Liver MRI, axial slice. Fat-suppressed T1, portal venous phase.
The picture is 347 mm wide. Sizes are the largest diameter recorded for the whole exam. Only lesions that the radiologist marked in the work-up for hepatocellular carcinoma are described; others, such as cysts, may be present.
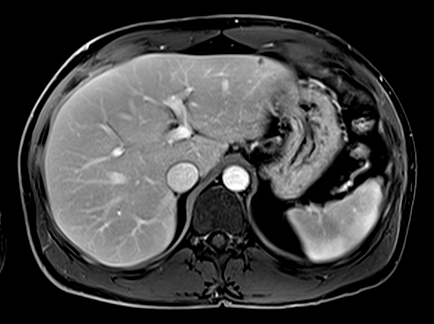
- Impression: No hepatocellular carcinoma was diagnosed in this patient. Chronic liver disease without cirrhosis.
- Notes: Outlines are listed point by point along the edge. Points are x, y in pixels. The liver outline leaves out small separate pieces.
The outline of the liver runs through (162, 54) (185, 57) (255, 57) (270, 60) (286, 70) (276, 81) (273, 92) (264, 108) (260, 127) (255, 137) (222, 139) (199, 129) (191, 120) (188, 108) (191, 95) (194, 92) (192, 85) (182, 86) (159, 100) (159, 107) (166, 115) (166, 125) (159, 136) (159, 144) (163, 149) (176, 148) (194, 138) (220, 143) (224, 145) (224, 148) (203, 175) (200, 166) (191, 160) (176, 162) (165, 170) (165, 184) (171, 191) (174, 200) (174, 213) (169, 236) (157, 252) (145, 260) (129, 264) (110, 263) (77, 243) (56, 219) (50, 203) (49, 179) (46, 169) (47, 151) (54, 127) (65, 106) (81, 90) (120, 66) (143, 57) (160, 56).